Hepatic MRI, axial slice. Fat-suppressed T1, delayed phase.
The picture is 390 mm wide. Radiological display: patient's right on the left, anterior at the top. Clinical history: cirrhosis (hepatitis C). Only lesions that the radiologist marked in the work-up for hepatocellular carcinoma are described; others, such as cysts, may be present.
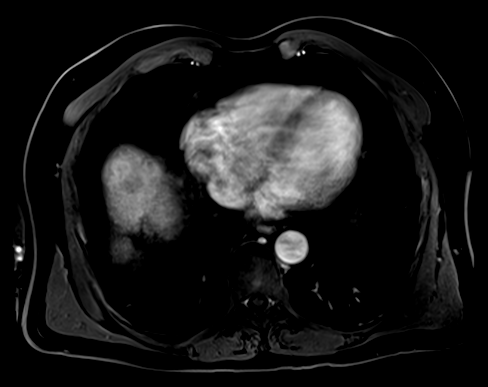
A 70 mm segment 8 mass is seen. It has nearly the same signal as the liver in the delayed phase. This slice passes off its center. An enhancing capsule in the delayed phase was recorded for this lesion. Washout in the delayed phase was recorded for this lesion and is subtle at most on this image.
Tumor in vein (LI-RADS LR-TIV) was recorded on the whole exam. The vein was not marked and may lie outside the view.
Recorded diagnosis: HCC.